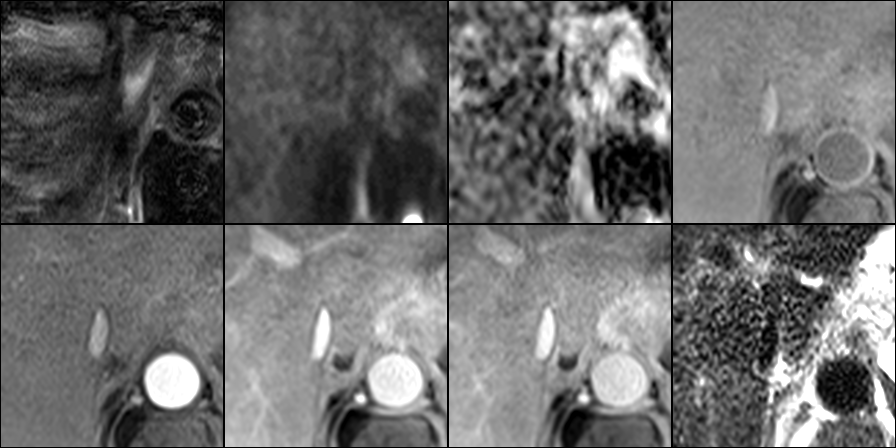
Liver MRI with gadolinium, a panel of eight enlarged axial views of the same region.
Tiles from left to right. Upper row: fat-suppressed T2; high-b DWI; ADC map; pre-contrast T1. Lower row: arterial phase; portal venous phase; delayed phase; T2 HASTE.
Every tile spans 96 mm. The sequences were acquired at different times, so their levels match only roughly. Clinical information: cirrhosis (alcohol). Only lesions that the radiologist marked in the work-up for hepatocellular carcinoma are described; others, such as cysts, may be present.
- Impression: This patient had no HCC.